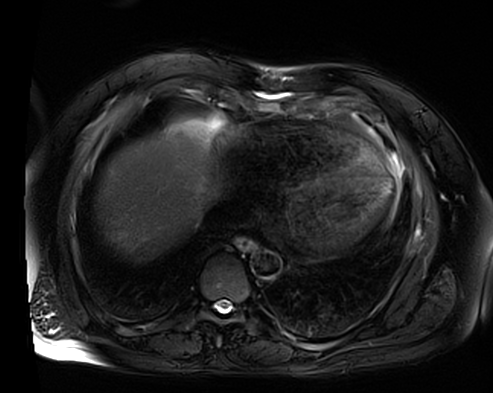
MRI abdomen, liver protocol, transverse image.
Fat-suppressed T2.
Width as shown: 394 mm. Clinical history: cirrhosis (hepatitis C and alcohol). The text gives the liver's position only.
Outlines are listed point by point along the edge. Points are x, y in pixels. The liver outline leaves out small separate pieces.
The outline of the liver runs through (155, 135) (189, 135) (197, 142) (200, 148) (201, 158) (203, 160) (203, 180) (206, 191) (197, 200) (187, 223) (186, 230) (177, 242) (167, 245) (159, 250) (140, 253) (121, 245) (106, 228) (102, 215) (102, 185) (106, 173) (111, 169) (120, 156) (137, 144).